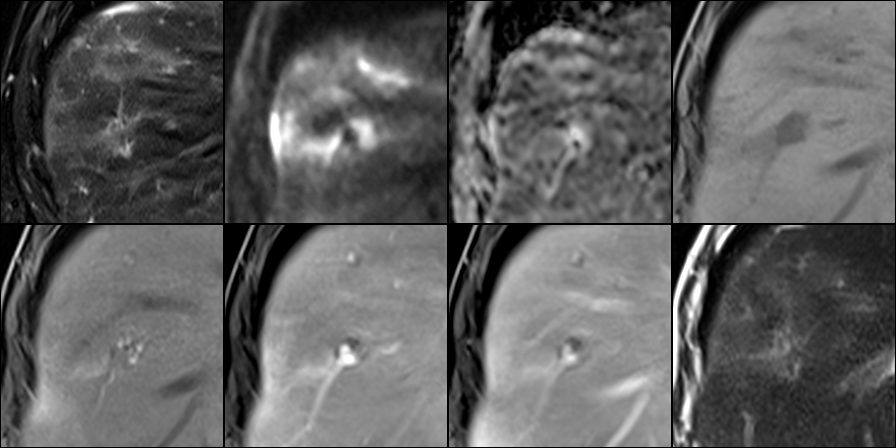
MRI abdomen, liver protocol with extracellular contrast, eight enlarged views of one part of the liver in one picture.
Top row, left to right: fat-suppressed T2; high-b DWI; ADC map; pre-contrast T1. Bottom row: arterial phase; portal venous phase; delayed phase; T2 HASTE.
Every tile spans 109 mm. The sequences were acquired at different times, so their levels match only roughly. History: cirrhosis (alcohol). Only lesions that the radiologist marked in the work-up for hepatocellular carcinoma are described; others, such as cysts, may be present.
Conclusion: No hepatocellular carcinoma was diagnosed in this patient.